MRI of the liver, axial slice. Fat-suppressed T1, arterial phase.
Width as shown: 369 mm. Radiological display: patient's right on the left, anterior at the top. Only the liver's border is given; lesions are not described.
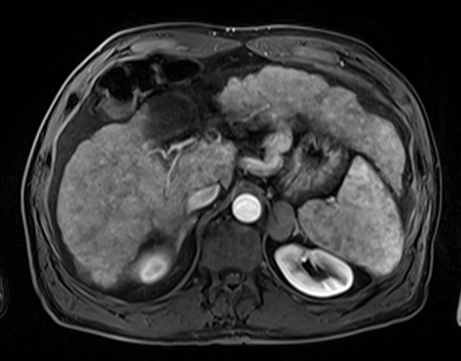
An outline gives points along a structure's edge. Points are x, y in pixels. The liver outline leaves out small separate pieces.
Liver outline: 137,117 140,119 139,127 148,148 153,154 153,157 171,174 175,172 181,159 185,156 214,145 225,148 230,144 232,151 228,167 230,178 227,186 219,177 209,182 193,186 185,191 181,198 181,205 183,209 182,219 175,231 171,235 166,230 153,226 140,239 118,280 111,285 105,285 94,281 90,277 89,270 69,248 58,214 60,196 68,168 78,149 83,144 91,142 104,128 128,125. A separate part of the liver in this plane: 267,68 276,68 301,75 309,75 322,82 328,88 342,89 354,97 355,102 363,112 375,119 387,123 403,153 398,171 398,181 401,193 398,194 396,187 384,170 366,151 357,149 343,136 331,133 317,118 305,114 277,116 269,111 260,111 245,117 228,110 219,101 219,96 226,89 231,79 245,80 250,76 257,76 261,74.